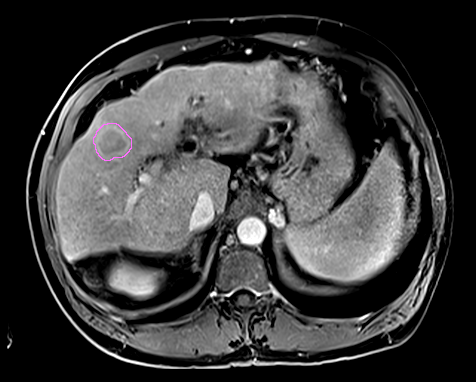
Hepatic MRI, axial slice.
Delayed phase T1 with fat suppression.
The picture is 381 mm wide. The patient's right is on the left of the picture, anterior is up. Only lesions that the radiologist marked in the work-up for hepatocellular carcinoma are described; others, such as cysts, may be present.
Description: This image shows a 2.8 cm observation in segment VIII. It is about isointense to the liver in the delayed phase and has an enhancing capsule.
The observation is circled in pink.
IMPRESSION: On the whole exam it was read as LI-RADS LR-5. HCC by imaging criteria.